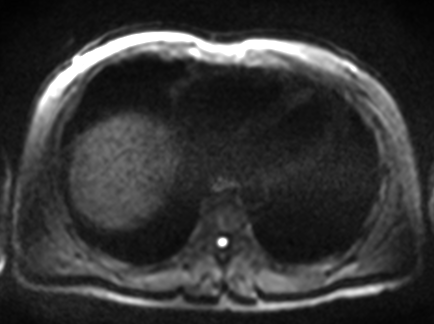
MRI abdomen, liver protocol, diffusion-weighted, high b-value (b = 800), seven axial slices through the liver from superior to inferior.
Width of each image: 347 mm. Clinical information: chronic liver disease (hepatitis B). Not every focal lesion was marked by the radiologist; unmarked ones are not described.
Image 1 of 7
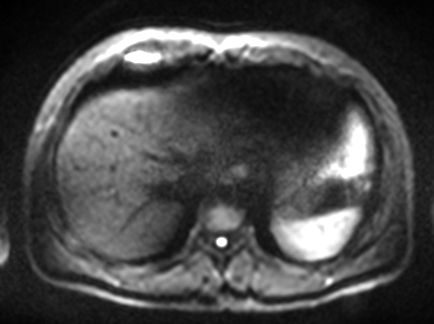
Image 2 of 7
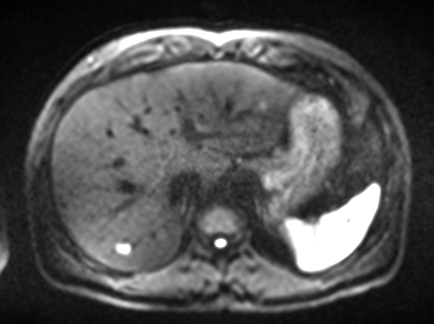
Image 3 of 7
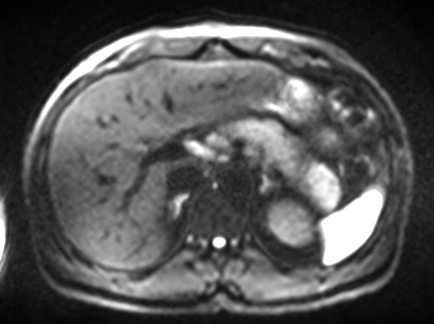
Image 4 of 7
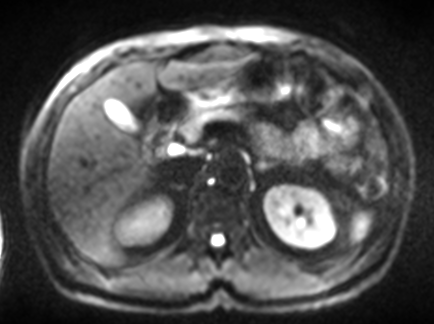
Image 5 of 7
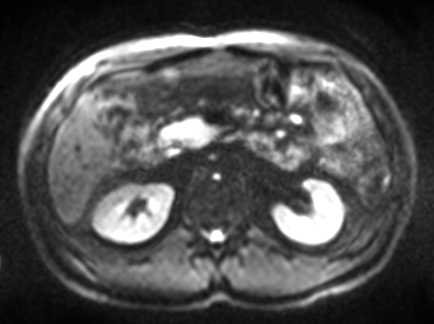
Image 6 of 7
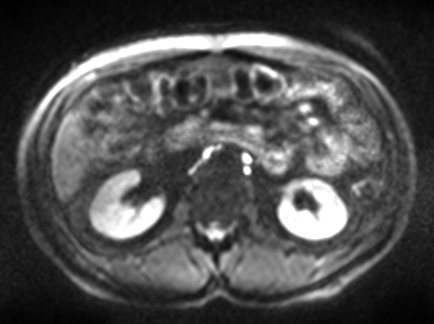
Image 7 of 7
IMPRESSION: No hepatocellular carcinoma was diagnosed in this patient.